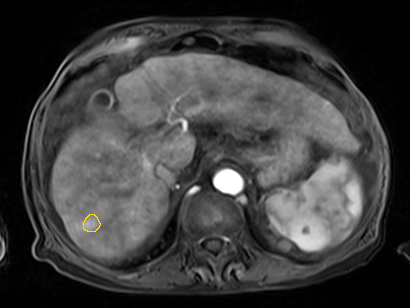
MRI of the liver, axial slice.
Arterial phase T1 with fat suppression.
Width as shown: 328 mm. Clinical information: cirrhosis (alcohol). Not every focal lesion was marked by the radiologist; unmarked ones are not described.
{"findings": "13 mm segment VII lesion. It is hyperenhancing in the arterial phase.",
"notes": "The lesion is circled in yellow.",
"impression": "On the whole exam it was read as LI-RADS LR-5. Biopsy: moderately differentiated hepatocellular carcinoma."}